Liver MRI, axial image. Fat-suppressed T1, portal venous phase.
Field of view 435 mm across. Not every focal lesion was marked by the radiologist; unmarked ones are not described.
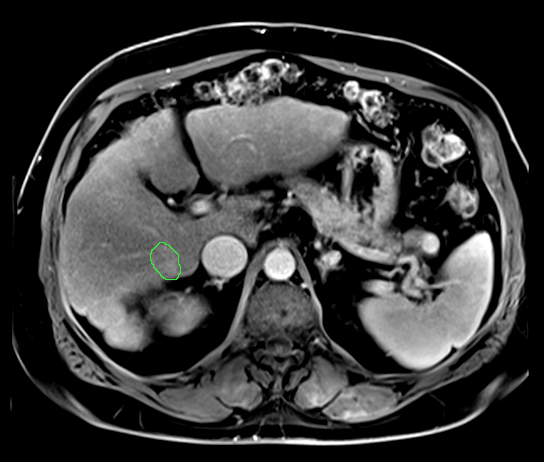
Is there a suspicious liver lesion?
A 32 mm segment VI lesion is seen. It shows no washout in the portal venous phase and has a non-enhancing capsule.
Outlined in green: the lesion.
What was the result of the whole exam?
With all sequences, the radiologist's category is LR-5 (definitely HCC). Diagnosed as hepatocellular carcinoma on imaging.